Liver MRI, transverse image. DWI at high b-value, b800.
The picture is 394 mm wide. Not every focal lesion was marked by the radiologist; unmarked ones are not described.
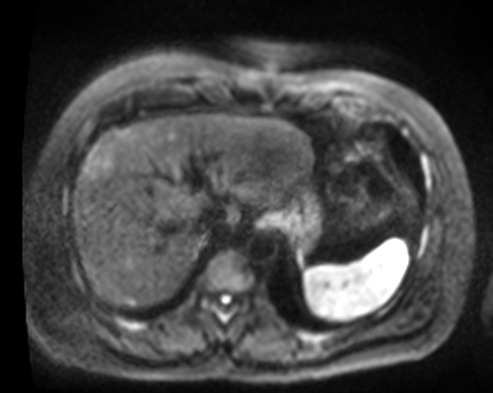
Description: A 3.5 cm observation in segment VIII is seen. It is hyperintense on high b-value diffusion. This image shows a 9 mm observation in segment IV. It has high signal on high b-value diffusion.
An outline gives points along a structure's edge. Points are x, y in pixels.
Outline of the observation in segment VIII: 96,153 106,153 115,161 113,172 103,180 90,180 82,172 82,165 86,159 90,155 94,155. The outline of the observation in segment IV runs through 170,133 174,133 172,141 168,139 168,135.
Impression: Whole exam. The observation in segment VIII: LR-5, biopsy-proven HCC. The observation in segment IV: LR-4, presumed dysplastic nodule.